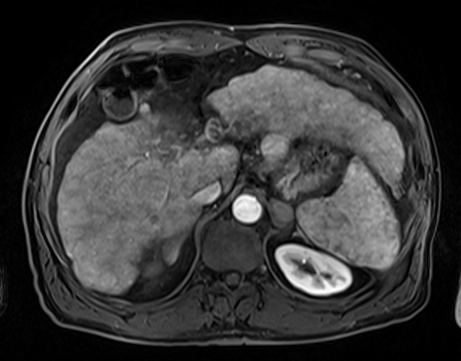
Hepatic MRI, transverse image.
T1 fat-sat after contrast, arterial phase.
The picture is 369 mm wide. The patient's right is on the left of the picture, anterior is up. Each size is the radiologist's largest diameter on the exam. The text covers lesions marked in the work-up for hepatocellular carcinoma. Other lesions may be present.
Reading: There is a 16 mm segment 7 lesion. It is brighter than the liver in the arterial phase.
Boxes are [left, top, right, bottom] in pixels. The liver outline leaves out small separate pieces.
Bounding box of the lesion: [101, 272, 117, 290].
Conclusion: On the whole exam it was read as LI-RADS LR-3. The radiologist's working diagnosis was a dysplastic nodule.
The liver lies within [59, 117, 235, 291]. A separate part of the liver in this plane: [209, 66, 402, 197].